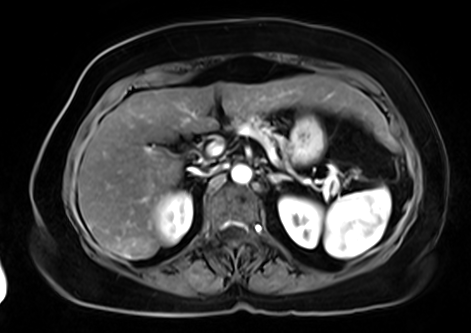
Hepatic MRI, axial slice.
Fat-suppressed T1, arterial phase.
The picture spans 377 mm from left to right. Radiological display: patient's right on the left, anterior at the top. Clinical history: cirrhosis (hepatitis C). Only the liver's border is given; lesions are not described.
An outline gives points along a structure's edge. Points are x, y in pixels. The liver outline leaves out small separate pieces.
The liver's border passes through (299, 76) (323, 77) (358, 91) (383, 116) (386, 128) (401, 147) (401, 152) (394, 150) (388, 142) (380, 139) (367, 122) (327, 107) (291, 105) (230, 114) (224, 105) (223, 95) (221, 94) (213, 100) (203, 114) (205, 119) (215, 122) (218, 128) (206, 132) (198, 132) (195, 129) (177, 129) (171, 140) (145, 140) (143, 142) (143, 146) (147, 149) (164, 154) (170, 159) (181, 161) (179, 180) (174, 182) (155, 201) (147, 215) (147, 222) (157, 246) (155, 249) (148, 255) (123, 257) (111, 251) (96, 238) (90, 230) (81, 208) (79, 199) (80, 174) (90, 143) (102, 128) (104, 119) (129, 97) (149, 91) (202, 88) (219, 82) (256, 85).